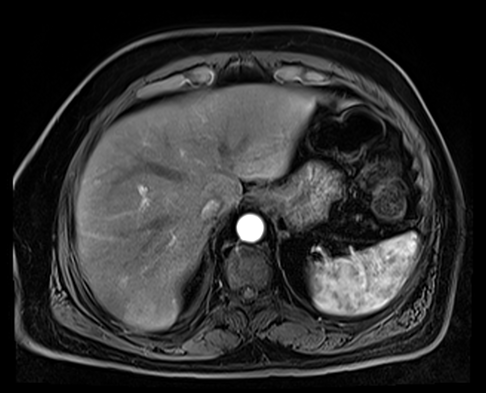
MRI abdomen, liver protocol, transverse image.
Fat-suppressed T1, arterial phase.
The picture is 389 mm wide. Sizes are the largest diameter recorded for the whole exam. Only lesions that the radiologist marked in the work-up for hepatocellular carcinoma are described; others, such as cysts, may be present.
- Findings: Lesion of 5.0 cm in segments 6 and 7. It shows arterial phase hyperenhancement. This slice passes off its center.
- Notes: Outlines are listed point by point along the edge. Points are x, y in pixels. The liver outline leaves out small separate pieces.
- Position: Outline of the lesion: (136, 291) (143, 291) (154, 304) (153, 319) (142, 324) (135, 324) (124, 316) (126, 306) (129, 303) (133, 293).
Liver outline: (248, 90) (275, 90) (298, 98) (303, 98) (309, 104) (307, 113) (288, 144) (282, 169) (278, 173) (272, 175) (239, 175) (236, 177) (236, 183) (238, 185) (238, 195) (236, 198) (222, 207) (222, 196) (212, 193) (199, 206) (197, 212) (198, 220) (203, 224) (209, 223) (211, 227) (199, 243) (193, 264) (179, 275) (172, 284) (174, 314) (167, 324) (140, 325) (124, 318) (115, 312) (99, 294) (90, 278) (81, 252) (81, 210) (83, 208) (84, 195) (92, 178) (95, 160) (99, 151) (111, 135) (123, 123) (133, 117) (197, 98) (209, 98) (211, 96) (222, 95) (224, 93) (246, 92).